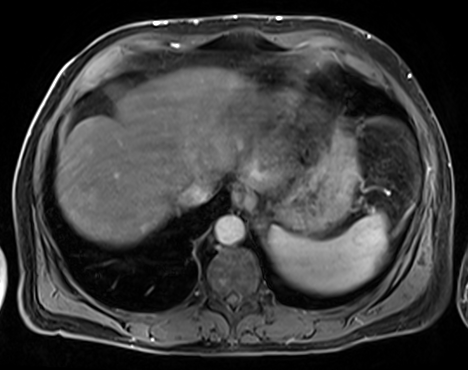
Liver MRI, transverse image.
T1 fat-sat after contrast, arterial phase.
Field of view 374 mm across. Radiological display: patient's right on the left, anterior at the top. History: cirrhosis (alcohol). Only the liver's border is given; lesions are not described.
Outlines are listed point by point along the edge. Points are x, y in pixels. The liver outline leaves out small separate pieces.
The outline of the liver runs through (192, 69) (232, 71) (246, 78) (258, 90) (265, 107) (269, 127) (266, 148) (260, 163) (243, 167) (231, 166) (225, 171) (214, 172) (205, 179) (198, 179) (189, 182) (174, 199) (177, 209) (139, 239) (129, 242) (114, 242) (103, 240) (85, 233) (77, 227) (64, 212) (58, 194) (58, 179) (61, 170) (63, 152) (71, 136) (77, 127) (84, 122) (100, 118) (118, 121) (119, 116) (116, 109) (118, 103) (125, 96) (161, 77) (179, 70).